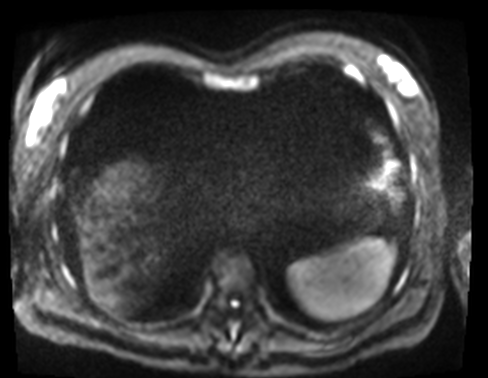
Liver MRI, axial slice.
Diffusion-weighted, high b-value (b = 800 s/mm²).
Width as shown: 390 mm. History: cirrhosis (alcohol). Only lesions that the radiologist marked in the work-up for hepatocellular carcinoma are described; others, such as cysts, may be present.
Summary: No hepatocellular carcinoma was diagnosed in this patient.